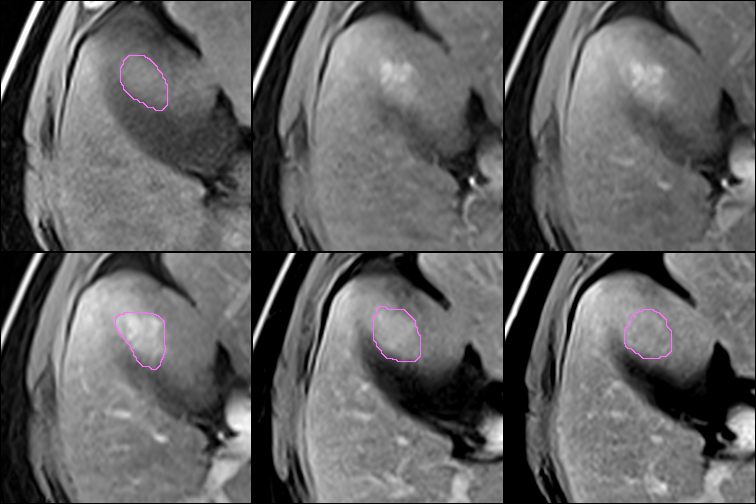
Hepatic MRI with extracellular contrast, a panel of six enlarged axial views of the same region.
Tiles from left to right. Upper row: pre-contrast T1; first of three arterial acquisitions; arterial phase, second of three in one breath-hold. Lower row: third of three arterial acquisitions; portal venous phase; delayed phase.
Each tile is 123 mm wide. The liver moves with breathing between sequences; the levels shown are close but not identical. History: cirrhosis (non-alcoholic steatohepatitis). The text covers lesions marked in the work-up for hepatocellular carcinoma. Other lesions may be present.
{"findings": "A 32 mm mass in segment 4 is seen. It is about isointense to the liver on pre-contrast T1. It is hyperenhancing in the arterial phase. It remains hyperintense to the liver in the portal venous phase without washout. It has nearly the same signal as the liver in the delayed phase. The radiologist also recorded an enhancing capsule in the delayed phase. Washout in the delayed phase was recorded for this lesion and is subtle at most on these views.",
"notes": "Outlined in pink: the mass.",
"impression": "Mass of 32 mm in segment 4. LR-5, definitely HCC. HCC by imaging criteria."}